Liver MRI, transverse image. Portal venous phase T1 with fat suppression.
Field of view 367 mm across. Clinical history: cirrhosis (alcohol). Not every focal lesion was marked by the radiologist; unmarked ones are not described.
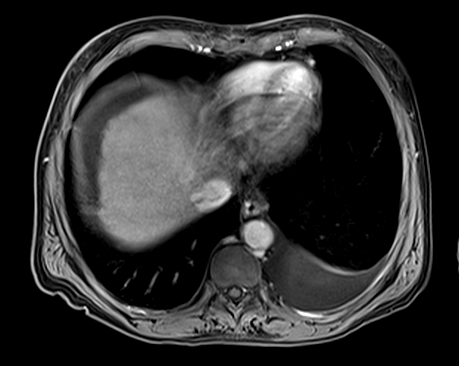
Description: 16 mm segment 8 lesion. It has nearly the same signal as the liver in the portal venous phase. The radiologist also recorded an enhancing capsule in the portal venous phase. Washout in the portal venous phase was recorded for this lesion and is subtle at most on this image.
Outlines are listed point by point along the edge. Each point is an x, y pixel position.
The outline of the lesion runs through (185, 169) (191, 169) (193, 171) (193, 176) (190, 181) (181, 181) (181, 176).